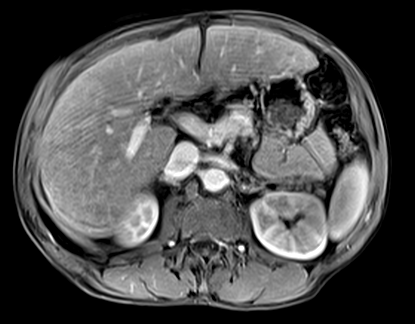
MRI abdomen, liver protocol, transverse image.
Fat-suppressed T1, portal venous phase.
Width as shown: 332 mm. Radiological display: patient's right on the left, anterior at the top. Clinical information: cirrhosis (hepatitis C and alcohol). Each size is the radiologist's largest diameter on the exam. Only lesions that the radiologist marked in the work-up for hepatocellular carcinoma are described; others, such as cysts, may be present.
Reading: A lesion of 22 mm in segment 5 is seen. It has nearly the same signal as the liver in the portal venous phase and is bordered by an enhancing capsule. It is cut away from its widest part here. Washout in the portal venous phase was recorded for this lesion and is subtle at most on this image.
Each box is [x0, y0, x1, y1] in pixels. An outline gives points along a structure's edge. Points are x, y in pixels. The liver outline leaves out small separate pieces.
Position of the lesion: [87, 84, 100, 99].
Impression: With all sequences, the radiologist's category is LI-RADS category LR-5 (definitely HCC). Biopsy showed poorly differentiated hepatocellular carcinoma.
The liver's border passes through 212,28 254,29 273,35 303,47 315,58 316,64 312,68 287,68 257,74 246,77 233,85 221,86 212,83 196,93 165,92 155,96 143,109 143,126 147,130 167,129 174,133 174,138 156,175 125,204 119,218 112,226 104,229 86,229 70,221 47,193 43,169 43,149 47,128 62,99 92,71 119,53 147,44 162,44 188,31 198,32 198,53 195,65 196,71 199,72 205,56 208,30.